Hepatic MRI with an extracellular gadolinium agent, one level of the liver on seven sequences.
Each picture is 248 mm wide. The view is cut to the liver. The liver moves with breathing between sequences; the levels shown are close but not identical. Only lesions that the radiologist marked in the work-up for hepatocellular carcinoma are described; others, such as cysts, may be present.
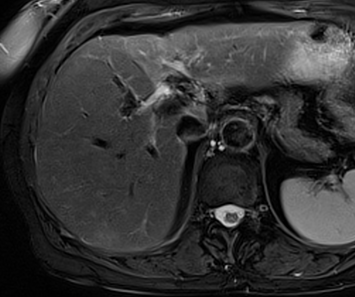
(1/7) Fat-suppressed T2.
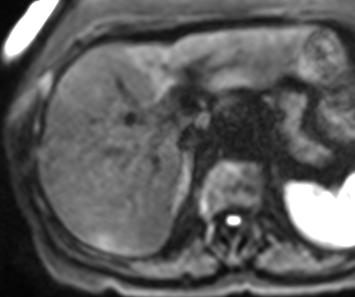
(2/7) DWI at high b-value, b800.
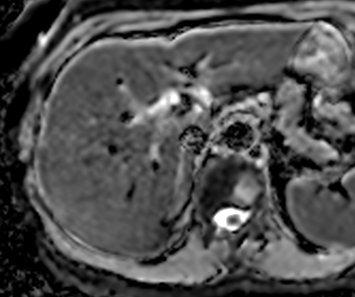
(3/7) Apparent diffusion coefficient map.
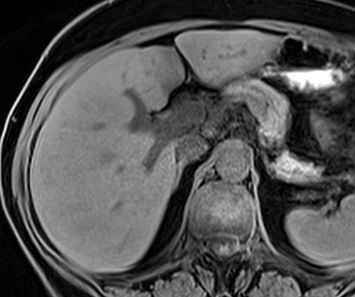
(4/7) Pre-contrast T1 with fat suppression.
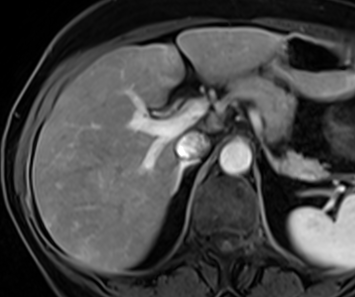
(5/7) T1 fat-sat after contrast, arterial phase.
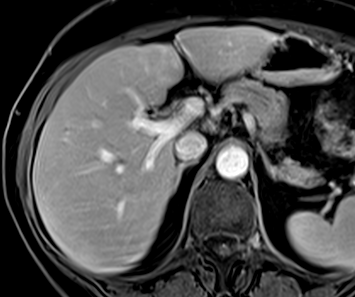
(6/7) T1 fat-sat after contrast, portal venous phase.
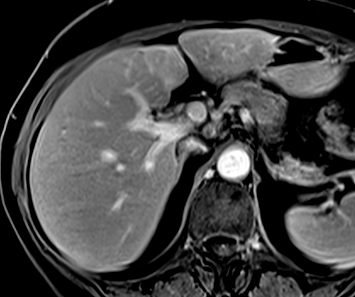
(7/7) T1 fat-sat after contrast, delayed phase.
Impression: No HCC was found on this exam. Known cirrhosis.